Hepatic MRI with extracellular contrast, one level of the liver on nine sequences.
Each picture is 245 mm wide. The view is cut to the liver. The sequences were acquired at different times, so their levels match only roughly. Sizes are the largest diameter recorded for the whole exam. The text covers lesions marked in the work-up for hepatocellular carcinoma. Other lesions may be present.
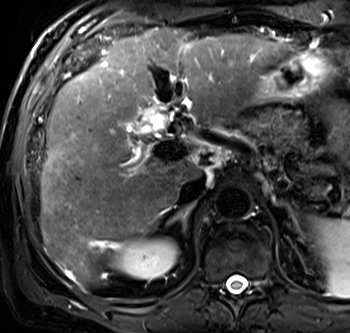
Image 1 of 9: T2 fat-sat. A 16 mm segment 3 lesion is mildly hyperintense on T2.
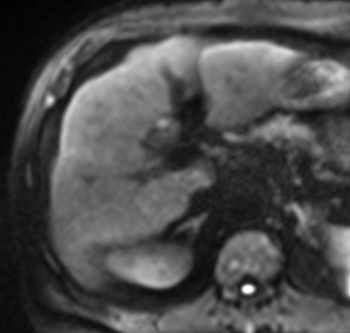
Image 2 of 9: Diffusion-weighted, high b-value (b = 600). The lesion is mildly hyperintense on high b-value diffusion.
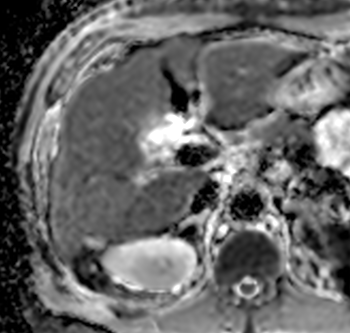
Image 3 of 9: Apparent diffusion coefficient map. The lesion can be seen on the ADC map.
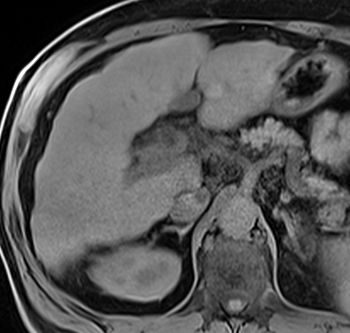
Image 4 of 9: Unenhanced T1 fat-sat. The lesion has nearly the same signal as the liver on pre-contrast T1.
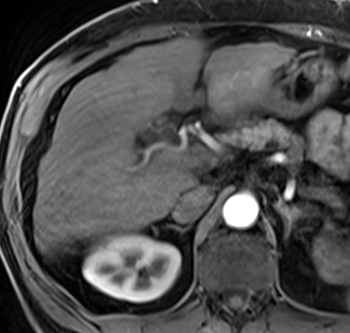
Image 5 of 9: Arterial phase, first of three in one breath-hold.
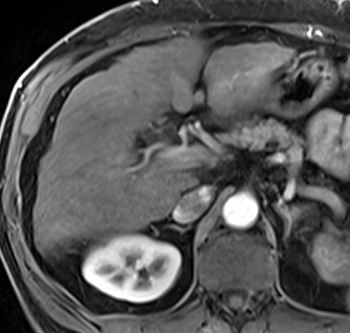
Image 6 of 9: Arterial phase, second of three in one breath-hold.
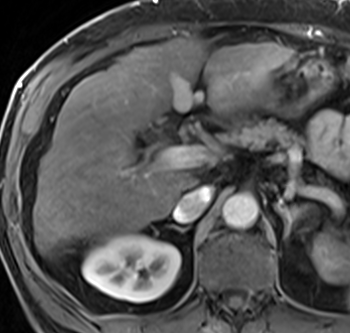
Image 7 of 9: Third of three arterial acquisitions. The lesion is brighter than the liver in the arterial phase.
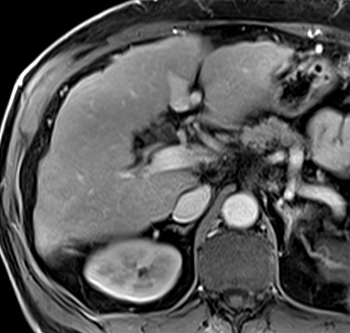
Image 8 of 9: Fat-suppressed T1, portal venous phase. The lesion shows no washout in the portal venous phase and shows no capsule.
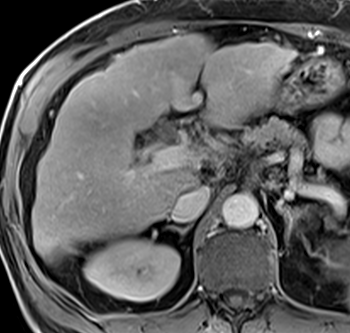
Image 9 of 9: Fat-suppressed T1, delayed phase. The lesion does not wash out in the delayed phase.
IMPRESSION: Lesion of 16 mm in segment 3. LR-4, probably HCC. The major features alone give LR-3; ancillary features allow a step up to LR-4. Biopsy: moderately differentiated hepatocellular carcinoma.